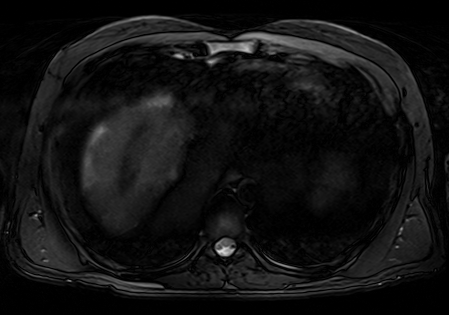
Liver MRI, T2 fat-sat, series of seven axial images through the liver, cranial to caudal.
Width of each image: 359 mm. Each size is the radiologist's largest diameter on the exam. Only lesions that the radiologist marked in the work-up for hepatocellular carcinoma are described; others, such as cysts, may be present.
Image 1 of 7
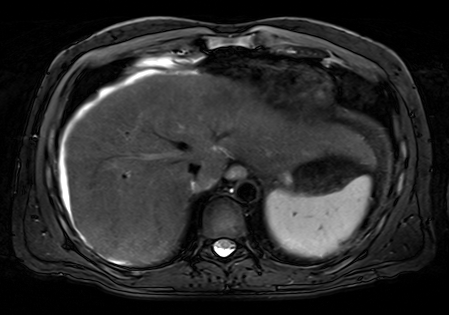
Image 2 of 7
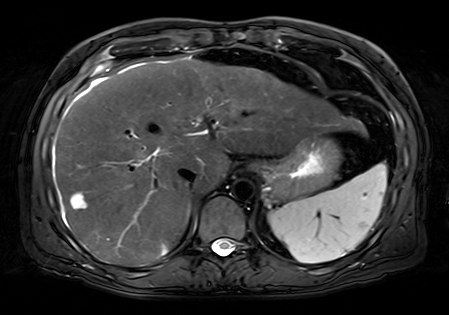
Image 3 of 7
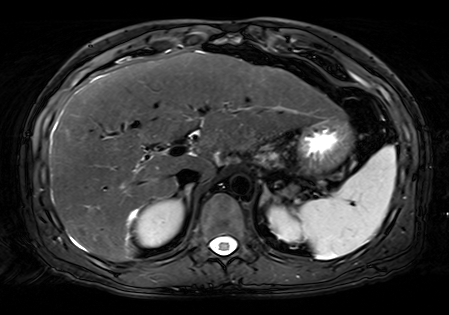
Image 4 of 7
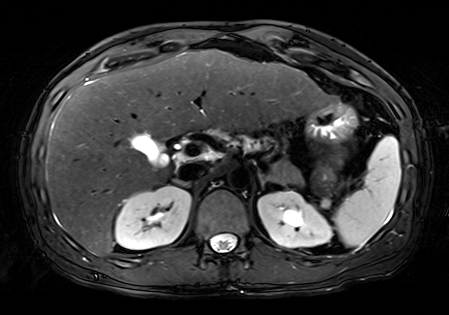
Image 5 of 7
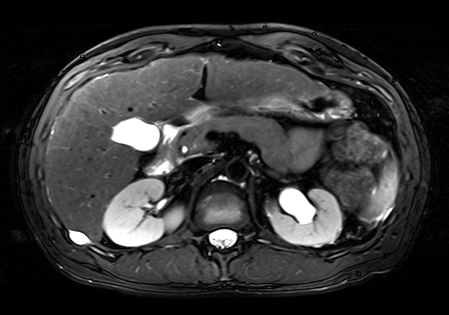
Image 6 of 7
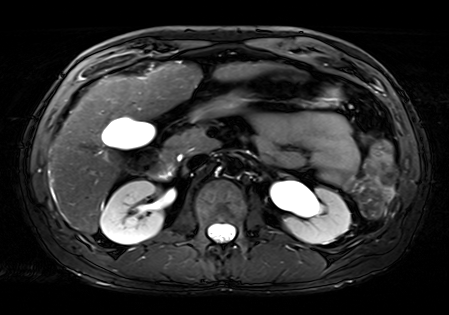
Image 7 of 7
Summary: No hepatocellular carcinoma was diagnosed in this patient. Known cirrhosis.